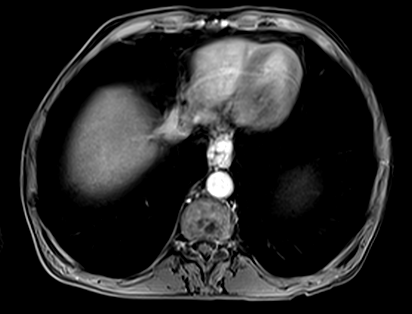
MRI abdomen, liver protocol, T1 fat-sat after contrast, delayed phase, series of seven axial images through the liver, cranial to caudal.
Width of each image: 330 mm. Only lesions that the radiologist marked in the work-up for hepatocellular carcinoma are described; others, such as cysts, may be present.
(1/7)
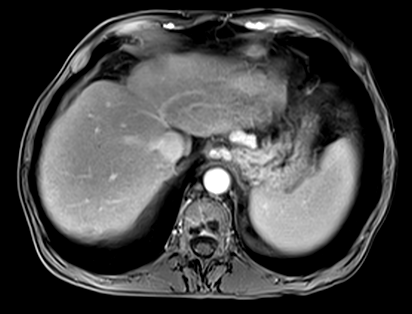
(2/7)
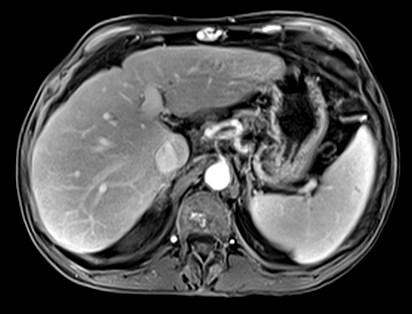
(3/7)
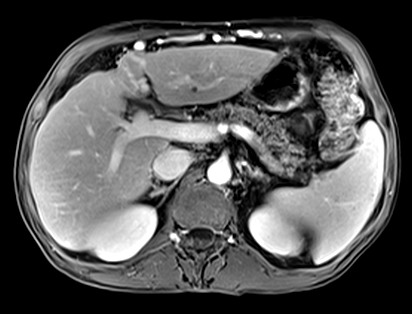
(4/7)
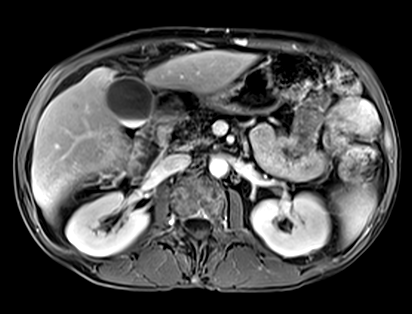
(5/7) A 15 mm segment 5 observation shows no washout in the delayed phase.
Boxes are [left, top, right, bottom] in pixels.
Bounding box of the observation in segment 5: [101, 130, 111, 146].
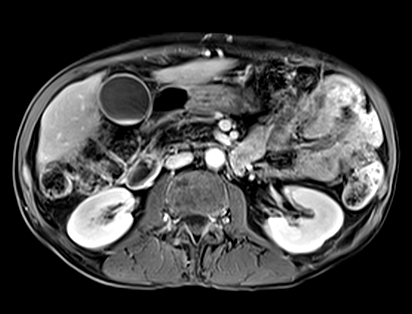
(6/7)
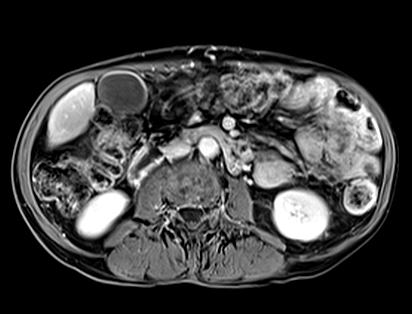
(7/7)
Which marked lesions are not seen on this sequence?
The 12 mm observation in segment 7 cannot be told from the liver in the delayed phase. The observation of 10 mm in segment 6 is not visible in the delayed phase.
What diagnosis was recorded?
Marked on the whole exam (three): observation of 10 mm in segment 6, LR-4, presumed dysplastic nodule; 12 mm segment 7 observation, LR-4, presumed dysplastic nodule; 15 mm segment 5 observation, LR-4, biopsy-proven HCC. Multiple tumors, early stage by the Barcelona criteria. Background: cirrhosis. The radiologist recorded mild cirrhotic distortion and varices as a sign of portal hypertension.